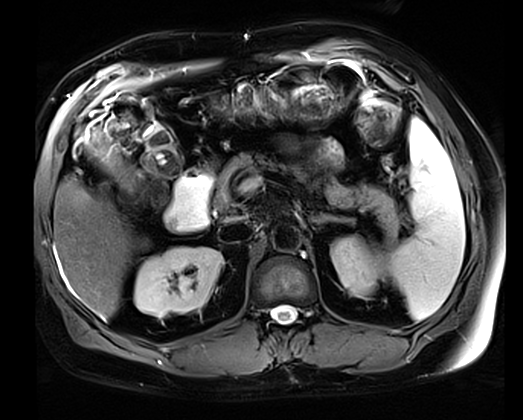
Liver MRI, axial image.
T2 with fat suppression.
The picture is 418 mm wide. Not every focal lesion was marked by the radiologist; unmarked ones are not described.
1.8 cm observation in segment 5. It is mildly hyperintense on T2.
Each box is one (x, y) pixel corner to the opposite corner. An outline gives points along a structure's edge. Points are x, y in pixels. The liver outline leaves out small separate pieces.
The outline of the observation runs through 78,189 83,191 86,195 86,208 77,208 72,203 72,195 75,194. Reading of the full exam: LR-4, probably HCC. The radiologist's working diagnosis was a dysplastic nodule.
The liver lies within (57, 182) to (136, 315).